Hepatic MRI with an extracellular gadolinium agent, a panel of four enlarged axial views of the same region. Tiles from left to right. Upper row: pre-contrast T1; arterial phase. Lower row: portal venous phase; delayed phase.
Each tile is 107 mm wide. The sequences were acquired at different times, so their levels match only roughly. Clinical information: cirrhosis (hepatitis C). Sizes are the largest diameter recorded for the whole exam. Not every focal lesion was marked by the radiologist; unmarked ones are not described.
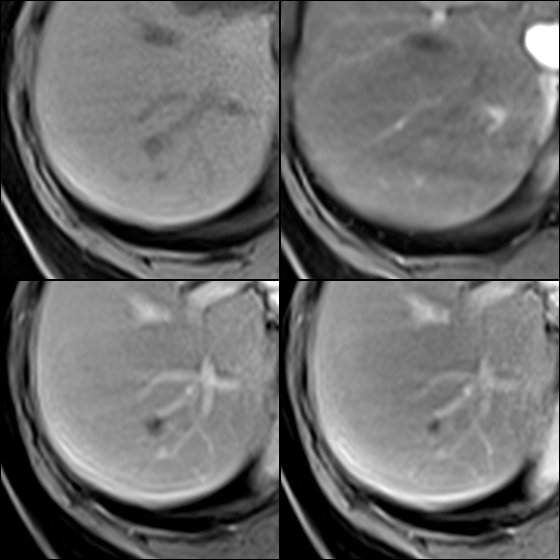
This image shows a 1.4 cm segment 6 lesion. It has low signal on pre-contrast T1. It is about isointense to the liver in the arterial phase. It is darker than the liver in the portal venous phase (washout). It shows washout in the delayed phase. It is cut away from its widest part on these views.
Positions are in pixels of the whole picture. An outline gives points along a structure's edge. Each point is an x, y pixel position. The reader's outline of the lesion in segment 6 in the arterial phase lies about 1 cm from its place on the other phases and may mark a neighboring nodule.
On the delayed phase tile, the outline of the lesion runs through 432,418 442,422 439,439 425,432 425,423. LR-M, probably or definitely malignant, not specific for HCC. Tissue diagnosis: moderately differentiated HCC.